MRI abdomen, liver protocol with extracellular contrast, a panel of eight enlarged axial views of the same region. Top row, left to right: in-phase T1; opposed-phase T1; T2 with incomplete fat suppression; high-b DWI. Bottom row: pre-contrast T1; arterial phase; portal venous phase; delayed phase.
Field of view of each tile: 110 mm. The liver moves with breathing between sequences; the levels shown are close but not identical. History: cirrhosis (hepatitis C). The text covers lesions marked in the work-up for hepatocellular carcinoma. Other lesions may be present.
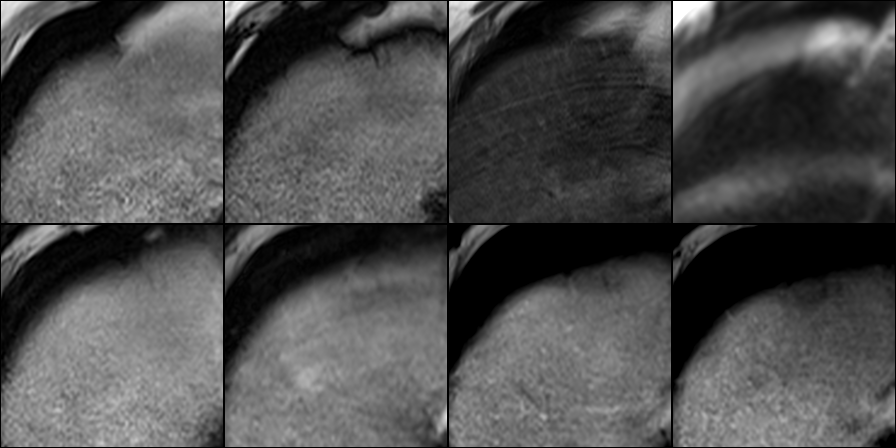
FINDINGS: There is a 14 mm segment 8 lesion. It shows arterial phase hyperenhancement. It is darker than the liver in the delayed phase (washout) and shows no capsule. It is not visible on high b-value diffusion, on pre-contrast T1 or in the portal venous phase.
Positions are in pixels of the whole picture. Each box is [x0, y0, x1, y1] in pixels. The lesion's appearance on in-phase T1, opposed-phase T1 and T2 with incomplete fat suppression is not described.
Position of the lesion on the arterial phase tile: [301, 369, 323, 389].
IMPRESSION: 14 mm segment 8 lesion. Major features: arterial phase hyperenhancement and washout. LR-4 (probably HCC). The major features alone would give LR-5; the radiologist chose one step lower. Recorded as a presumed dysplastic nodule; not diagnosed as HCC.